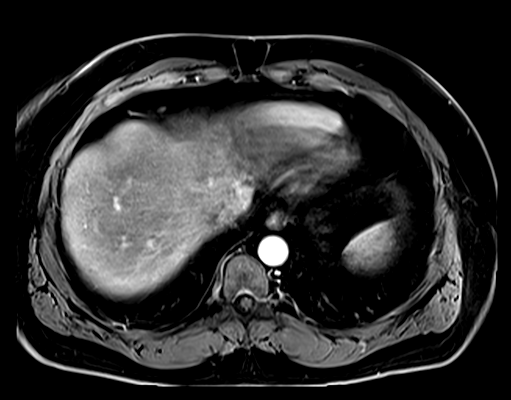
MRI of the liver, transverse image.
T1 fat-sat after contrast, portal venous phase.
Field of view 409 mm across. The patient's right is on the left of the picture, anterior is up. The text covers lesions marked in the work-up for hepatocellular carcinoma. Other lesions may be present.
No hepatocellular carcinoma was diagnosed in this patient. Chronic liver disease without cirrhosis.
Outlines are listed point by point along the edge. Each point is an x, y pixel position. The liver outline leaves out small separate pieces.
The liver's border passes through 224,115 236,115 233,123 233,133 244,155 251,163 258,177 258,180 252,186 237,187 233,190 230,208 235,213 234,217 224,225 206,234 190,250 172,273 170,273 157,286 126,294 110,294 107,292 101,292 92,286 77,262 74,252 66,246 65,239 63,237 63,203 66,198 66,182 68,179 68,173 73,162 83,152 92,151 93,149 98,148 125,124 147,123 151,126 160,127 168,132 179,132 185,129 192,129.